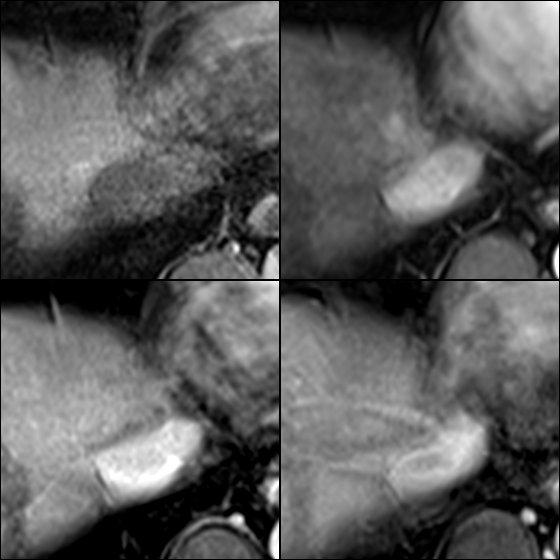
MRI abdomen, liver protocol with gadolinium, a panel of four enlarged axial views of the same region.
Top row, left to right: pre-contrast T1; arterial phase. Bottom row: portal venous phase; delayed phase.
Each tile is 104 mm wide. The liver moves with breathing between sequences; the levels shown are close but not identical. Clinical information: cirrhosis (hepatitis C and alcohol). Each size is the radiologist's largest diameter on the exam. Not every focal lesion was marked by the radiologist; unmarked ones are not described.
{"findings": "There is a 12 mm segment 4 nodule. It is hyperenhancing in the arterial phase. It has no correlate on pre-contrast T1, in the portal venous phase or in the delayed phase.",
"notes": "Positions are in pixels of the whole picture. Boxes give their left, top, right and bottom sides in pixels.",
"position": "Position of the nodule on the arterial phase tile: left=380, top=113, right=403, bottom=142.", "impression": "Nodule of 12 mm in segment 4. Major features: arterial phase hyperenhancement. LI-RADS LR-4. The major features alone give LR-3; ancillary features allow a step up to LR-4. Recorded as a presumed dysplastic nodule; not diagnosed as HCC."}